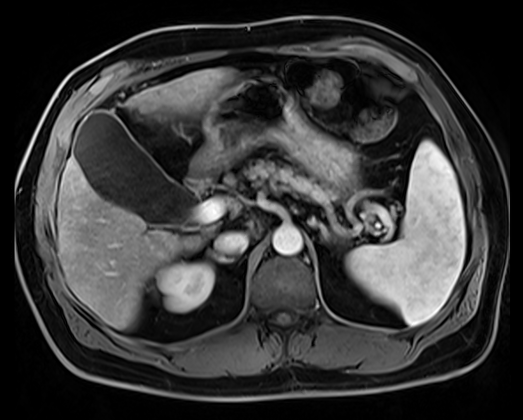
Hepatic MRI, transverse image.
Arterial phase T1 with fat suppression.
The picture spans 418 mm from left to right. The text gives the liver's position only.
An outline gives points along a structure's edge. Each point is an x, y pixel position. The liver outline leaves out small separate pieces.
The outline of the liver runs through (71, 166) (103, 205) (140, 219) (140, 227) (145, 232) (163, 234) (174, 238) (192, 238) (204, 234) (211, 226) (218, 223) (198, 244) (198, 246) (188, 249) (178, 249) (165, 257) (158, 258) (143, 270) (136, 285) (135, 296) (131, 307) (128, 314) (123, 319) (108, 314) (80, 292) (72, 280) (63, 255) (64, 194) (67, 174). A separate part of the liver in this plane: (211, 72) (233, 73) (234, 81) (218, 89) (212, 96) (212, 100) (197, 115) (159, 113) (142, 107) (137, 103) (129, 103) (142, 95) (161, 90) (183, 78) (198, 77).